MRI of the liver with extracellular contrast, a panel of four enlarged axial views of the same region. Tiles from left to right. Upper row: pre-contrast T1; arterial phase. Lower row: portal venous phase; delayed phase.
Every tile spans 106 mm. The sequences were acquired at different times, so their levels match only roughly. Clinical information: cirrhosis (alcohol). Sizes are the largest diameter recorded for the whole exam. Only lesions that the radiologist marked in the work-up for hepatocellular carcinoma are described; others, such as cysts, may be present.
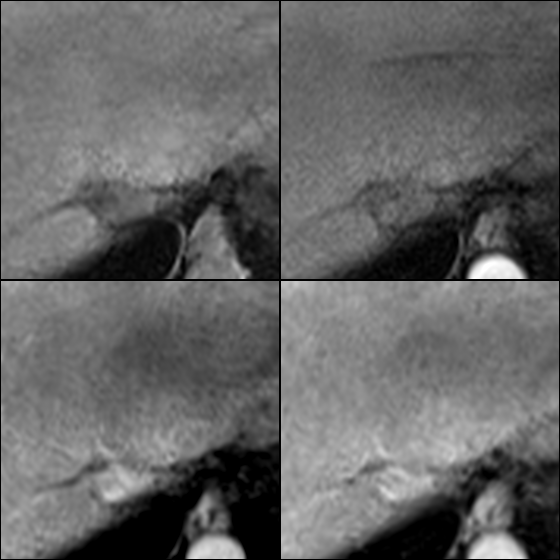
This patient had no HCC.